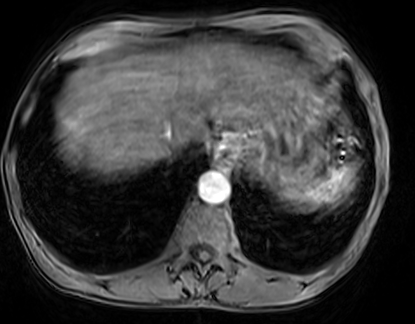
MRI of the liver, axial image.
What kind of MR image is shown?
T1 fat-sat after contrast, arterial phase.
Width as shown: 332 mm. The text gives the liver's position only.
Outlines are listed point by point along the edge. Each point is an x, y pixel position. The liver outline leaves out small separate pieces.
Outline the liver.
The outline of the liver runs through (200, 49) (239, 49) (284, 55) (296, 62) (304, 71) (301, 74) (279, 78) (264, 93) (253, 98) (223, 101) (201, 110) (198, 113) (199, 118) (189, 126) (187, 137) (176, 141) (168, 148) (158, 153) (133, 161) (110, 164) (84, 164) (75, 156) (69, 142) (67, 103) (74, 91) (86, 78) (97, 72) (118, 68) (130, 63) (156, 57) (178, 55).